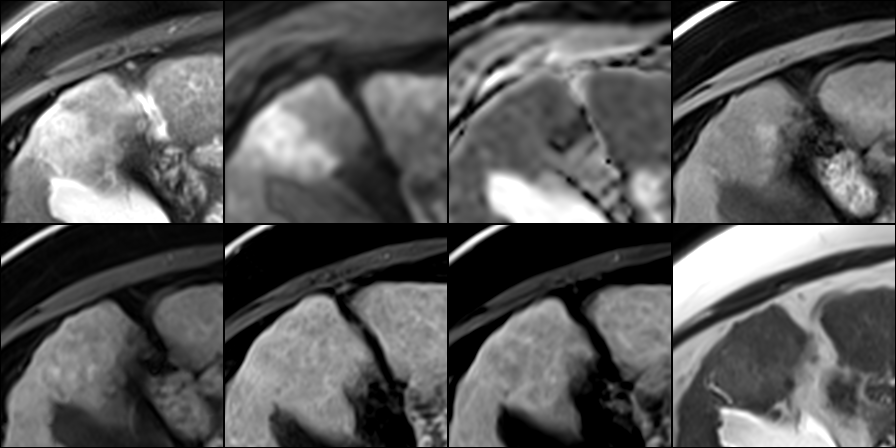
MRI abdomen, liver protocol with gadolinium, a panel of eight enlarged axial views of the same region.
Top row, left to right: fat-suppressed T2; high-b DWI; ADC map; pre-contrast T1. Bottom row: arterial phase; portal venous phase; delayed phase; T2 HASTE.
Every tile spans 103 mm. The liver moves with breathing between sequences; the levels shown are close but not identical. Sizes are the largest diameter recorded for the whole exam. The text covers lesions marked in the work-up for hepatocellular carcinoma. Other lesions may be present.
{"findings": "This image shows a 4.5 cm lesion in segment IV. It is hyperintense on high b-value diffusion. It is brighter than the liver in the arterial phase. It is about isointense to the liver in the portal venous phase. It is partly darker than the liver in the delayed phase (subtle washout). It cannot be told from the liver on the ADC map or on pre-contrast T1.",
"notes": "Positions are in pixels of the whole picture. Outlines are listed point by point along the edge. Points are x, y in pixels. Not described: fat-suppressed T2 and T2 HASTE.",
"position": "On the arterial phase tile, the outline of the lesion runs through (66, 356) (76, 356) (87, 362) (91, 367) (91, 376) (84, 387) (77, 388) (64, 399) (58, 399) (41, 382) (41, 372) (48, 359).", "impression": "4.5 cm segment IV lesion. Major features: arterial phase hyperenhancement and washout. LR-5 (definitely HCC). Diagnosed as hepatocellular carcinoma on imaging."}